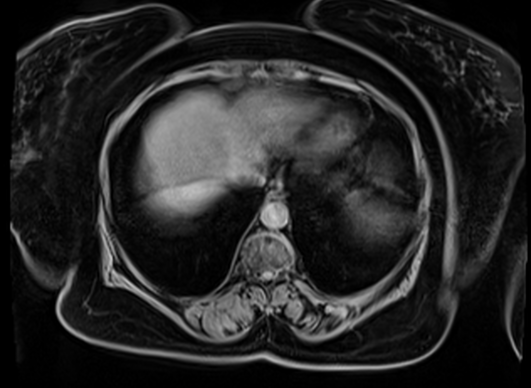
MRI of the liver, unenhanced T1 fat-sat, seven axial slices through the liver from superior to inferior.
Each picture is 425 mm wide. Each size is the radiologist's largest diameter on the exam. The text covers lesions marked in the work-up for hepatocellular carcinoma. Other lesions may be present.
(1/7)
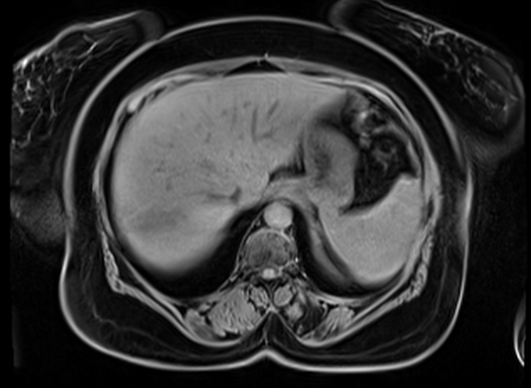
(2/7)
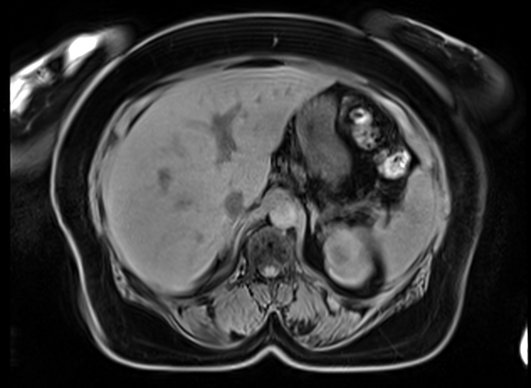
(3/7)
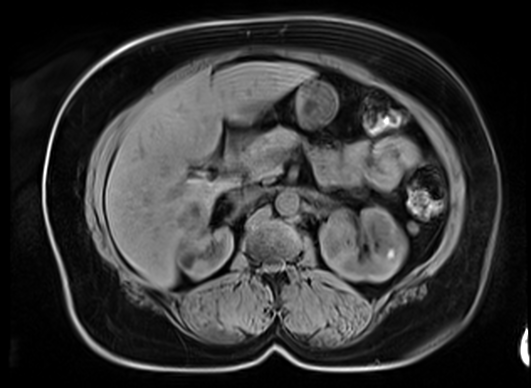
(4/7) A lesion of 30 mm in segment 7 is hypointense on pre-contrast T1.
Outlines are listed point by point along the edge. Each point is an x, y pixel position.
The outline of the lesion in segment 7 runs through 192,205 204,205 206,207 209,212 209,226 202,234 197,236 185,236 180,231 180,215.
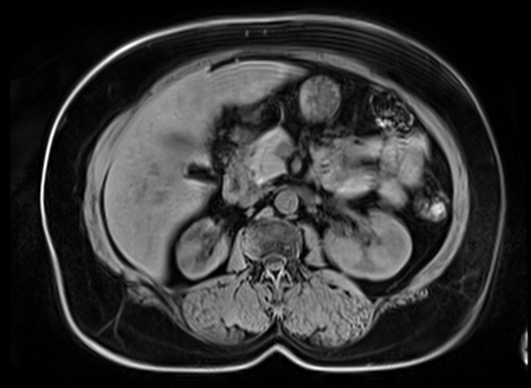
(5/7)
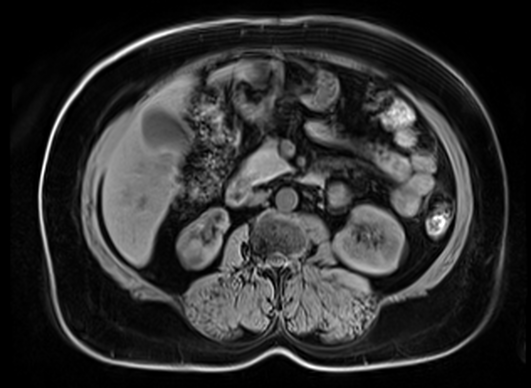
(6/7) A lesion of 18 mm in segment 5 is hypointense on pre-contrast T1. The outline of the lesion in segment 5 runs through 158,165 168,166 170,168 170,174 167,177 158,175 155,170.
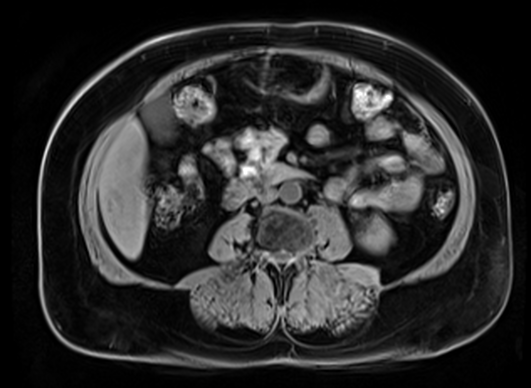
(7/7)
Impression: Marked on the whole exam (two): 30 mm segment 7 lesion, LR-5, biopsy-proven HCC; 18 mm lesion in segment 5, LR-5, HCC by imaging. Recorded pattern: multiple tumors; Barcelona criteria: early stage. Background: cirrhosis. Background liver as recorded for the exam: no cirrhotic distortion.